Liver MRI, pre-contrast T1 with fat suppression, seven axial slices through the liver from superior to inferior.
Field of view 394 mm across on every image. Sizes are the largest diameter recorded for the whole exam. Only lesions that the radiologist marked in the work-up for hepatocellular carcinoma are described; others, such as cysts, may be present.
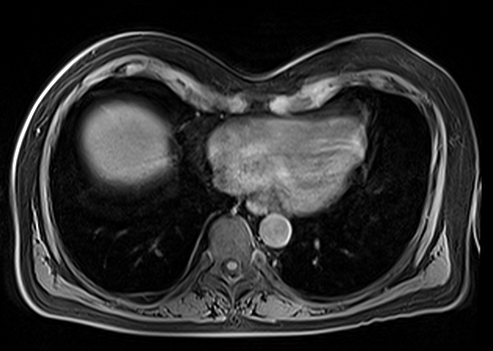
Image 1
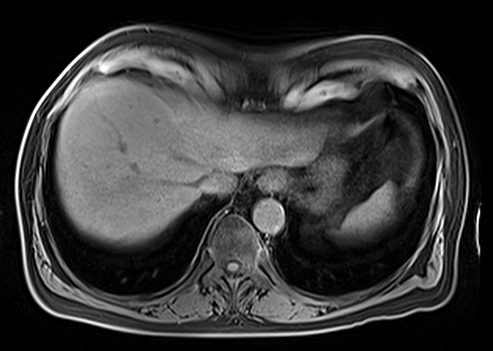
Image 2: A 30 mm segment VII lesion is hypointense on pre-contrast T1.
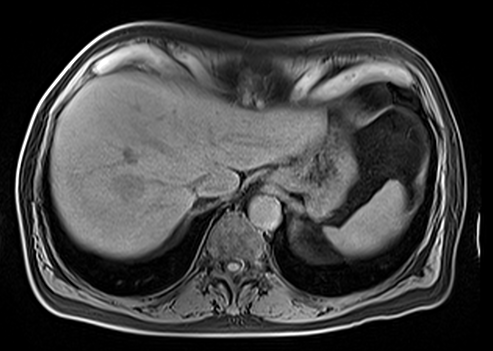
Image 3: The lesion is seen again.
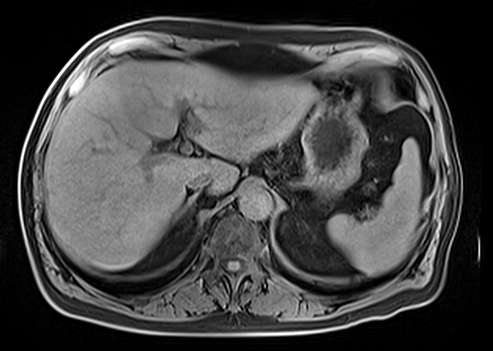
Image 4
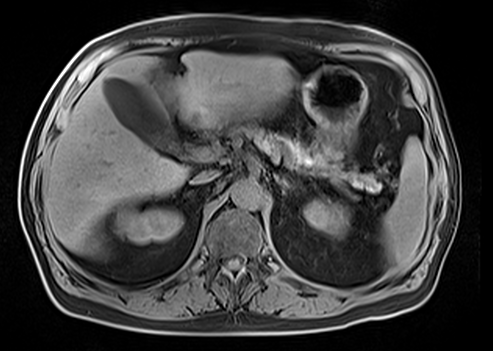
Image 5
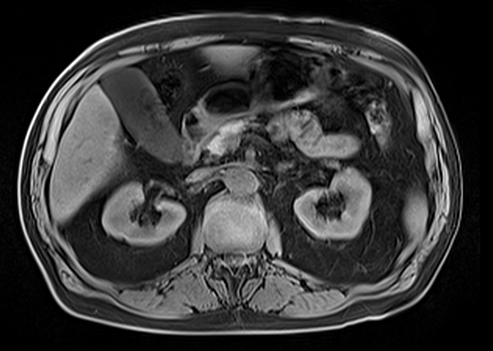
Image 6
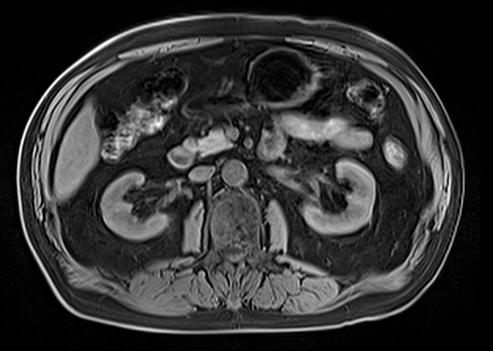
Image 7
- Impression: Marked on the whole exam (one): 30 mm lesion in segment VII, LR-5, biopsy-proven HCC. Single tumor, early stage by the Barcelona criteria. The liver is cirrhotic. Background liver as recorded for the exam: no cirrhotic distortion.